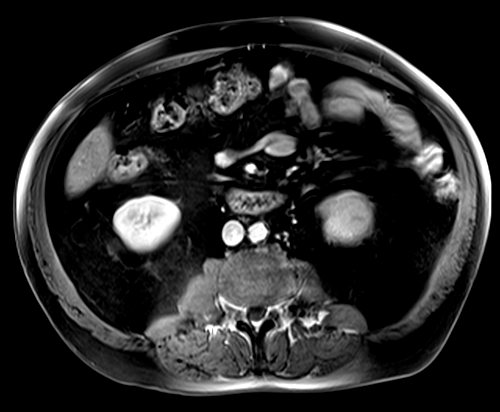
MRI of the liver, axial slice.
Portal venous phase T1 with fat suppression.
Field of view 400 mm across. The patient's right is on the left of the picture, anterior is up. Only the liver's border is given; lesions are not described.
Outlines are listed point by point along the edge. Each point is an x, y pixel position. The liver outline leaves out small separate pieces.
The outline of the liver runs through 98,126 105,126 109,130 108,155 103,166 97,177 83,189 67,189 65,185 65,177 68,173 70,161 85,142 85,138.